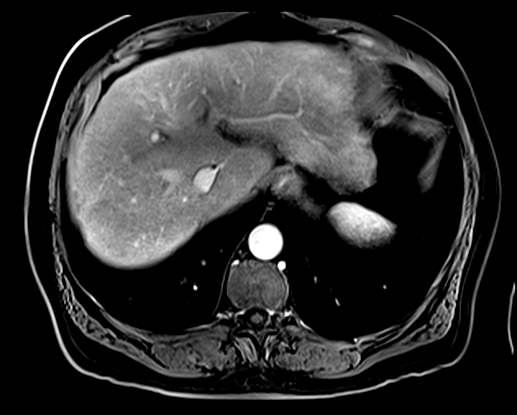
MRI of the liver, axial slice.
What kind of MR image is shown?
Fat-suppressed T1, portal venous phase.
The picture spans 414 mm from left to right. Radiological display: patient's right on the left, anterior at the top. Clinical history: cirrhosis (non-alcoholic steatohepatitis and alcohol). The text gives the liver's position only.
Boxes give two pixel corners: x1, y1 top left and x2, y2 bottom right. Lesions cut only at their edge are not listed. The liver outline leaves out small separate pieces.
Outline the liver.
Bounding box of the liver: x1=74 y1=44 x2=373 y2=263.